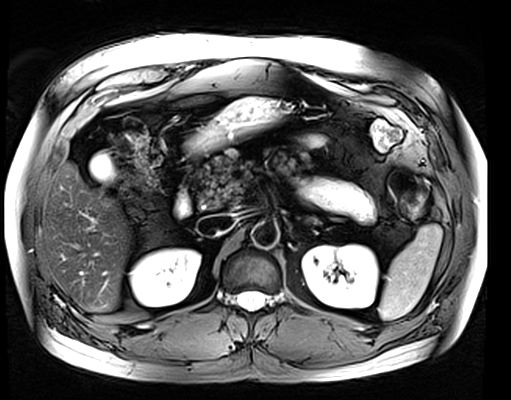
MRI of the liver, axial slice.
T2 fat-sat.
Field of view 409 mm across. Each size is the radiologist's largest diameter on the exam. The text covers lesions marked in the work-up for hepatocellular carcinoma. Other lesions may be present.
Impression: No HCC was found on this exam. No cirrhosis was recorded.
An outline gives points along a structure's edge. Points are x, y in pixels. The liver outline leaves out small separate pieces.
Liver outline: (67, 165) (70, 165) (74, 169) (74, 173) (77, 176) (80, 186) (87, 193) (103, 201) (108, 201) (113, 206) (119, 220) (128, 234) (130, 246) (117, 280) (116, 299) (109, 308) (93, 308) (91, 306) (87, 306) (80, 300) (62, 279) (50, 253) (47, 239) (48, 204) (53, 195) (54, 187) (59, 181) (59, 178). A separate part of the liver in this plane: (197, 96) (209, 96) (211, 100) (196, 101) (188, 104) (180, 103).